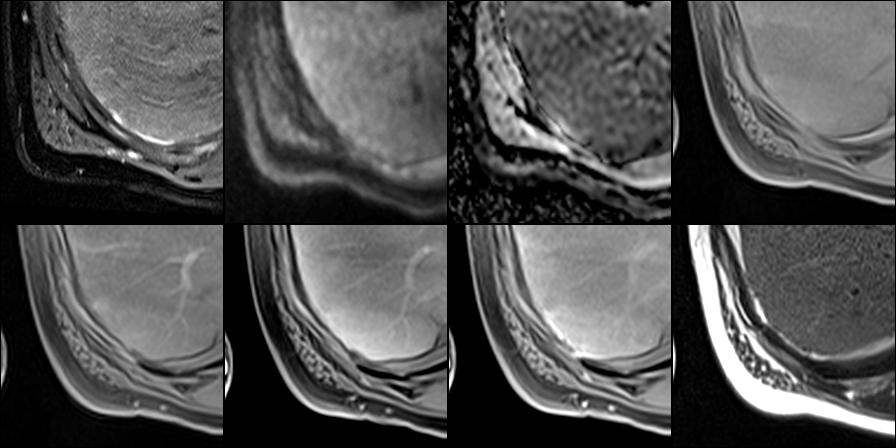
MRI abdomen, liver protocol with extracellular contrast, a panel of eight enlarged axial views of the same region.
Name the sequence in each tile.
Tiles from left to right. Upper row: fat-suppressed T2; high-b DWI; ADC map; pre-contrast T1. Lower row: arterial phase; portal venous phase; delayed phase; T2 HASTE.
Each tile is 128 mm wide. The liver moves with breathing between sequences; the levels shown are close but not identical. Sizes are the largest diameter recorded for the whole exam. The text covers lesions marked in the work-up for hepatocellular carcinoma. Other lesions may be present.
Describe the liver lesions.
An observation of 13 mm in segment VII is seen. It is hyperenhancing in the arterial phase. It is about isointense to the liver in the portal venous phase and has an enhancing capsule. It is about isointense to the liver in the delayed phase. It has no correlate on T2, on high b-value diffusion, on the ADC map or on pre-contrast T1. Washout was recorded for this lesion and is subtle at most on these views. There is no restricted diffusion.
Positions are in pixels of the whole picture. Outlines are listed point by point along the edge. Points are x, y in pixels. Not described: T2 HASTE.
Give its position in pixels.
Outline of the observation on the arterial phase tile: (102, 296) (107, 299) (109, 307) (104, 312) (97, 312) (94, 309) (94, 300). On the portal venous phase tile, the outline of the observation runs through (324, 294) (331, 300) (331, 307) (328, 312) (323, 312) (318, 305) (320, 297).
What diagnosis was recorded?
13 mm observation in segment VII. Major LI-RADS features recorded: arterial phase hyperenhancement, washout and an enhancing capsule. LR-5 (definitely HCC). Diagnosed as hepatocellular carcinoma on imaging.